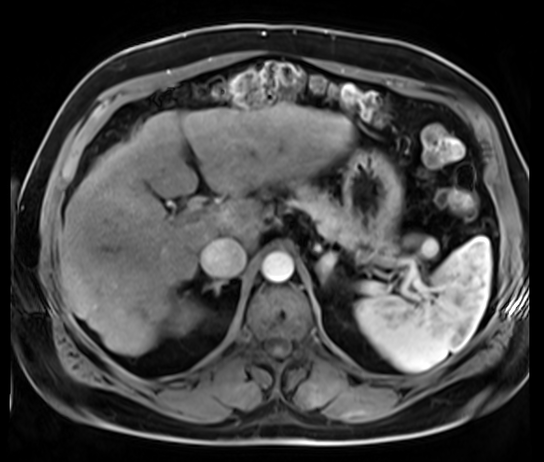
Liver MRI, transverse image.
Fat-suppressed T1, arterial phase.
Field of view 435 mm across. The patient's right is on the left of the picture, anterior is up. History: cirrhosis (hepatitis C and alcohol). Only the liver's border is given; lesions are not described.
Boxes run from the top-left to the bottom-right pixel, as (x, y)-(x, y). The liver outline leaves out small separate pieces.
Bounding box of the liver: (63, 106)-(349, 354).